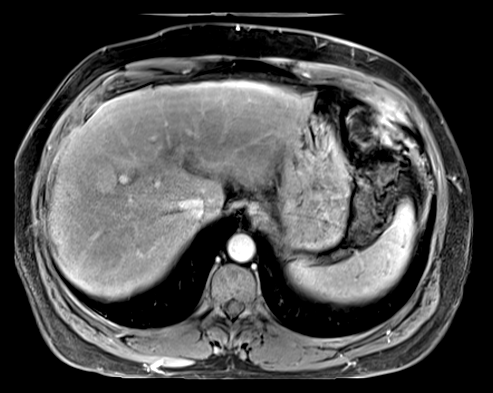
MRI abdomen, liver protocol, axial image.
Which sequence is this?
Fat-suppressed T1, portal venous phase.
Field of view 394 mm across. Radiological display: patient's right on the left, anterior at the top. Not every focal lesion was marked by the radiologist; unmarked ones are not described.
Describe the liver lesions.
There is a lesion in segment VIII. It has nearly the same signal as the liver in the portal venous phase. This slice passes off its center. The radiologist also recorded an enhancing capsule in the portal venous phase. Washout in the portal venous phase was recorded for this lesion and is subtle at most on this image.
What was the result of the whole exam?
Reading of the full exam: LI-RADS category LR-5 (definitely HCC). Diagnosed as hepatocellular carcinoma on imaging.